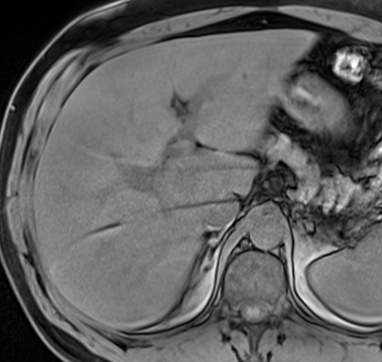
MRI of the liver with gadolinium, six axial images at one level of the liver.
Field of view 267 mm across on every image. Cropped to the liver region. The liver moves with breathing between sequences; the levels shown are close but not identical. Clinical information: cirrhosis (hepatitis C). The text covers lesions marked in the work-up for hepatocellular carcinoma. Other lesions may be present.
1. Unenhanced T1 fat-sat. A 19 mm lesion in segment 7 has nearly the same signal as the liver on pre-contrast T1.
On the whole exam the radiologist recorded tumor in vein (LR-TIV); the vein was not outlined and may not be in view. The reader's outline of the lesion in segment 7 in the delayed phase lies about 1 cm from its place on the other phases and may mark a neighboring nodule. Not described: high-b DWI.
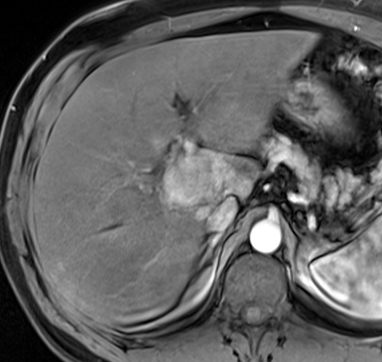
2. Arterial phase T1 with fat suppression. The lesion in segment 7 is hyperintense in the arterial phase.
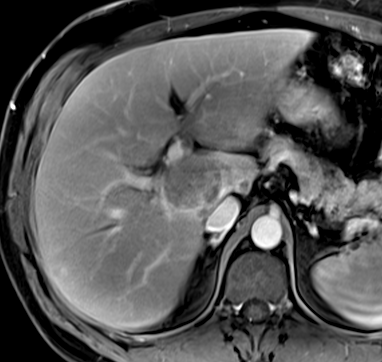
3. T1 fat-sat after contrast, portal venous phase. The lesion in segment 7 is about isointense to the liver in the portal venous phase and has an enhancing capsule.
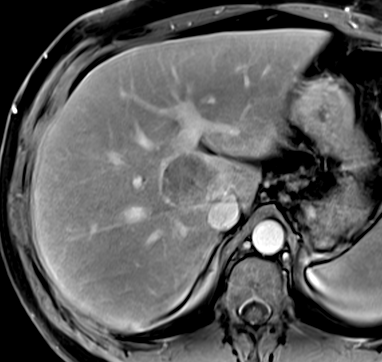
4. T1 fat-sat after contrast, delayed phase. The lesion in segment 7 is about isointense to the liver in the delayed phase.
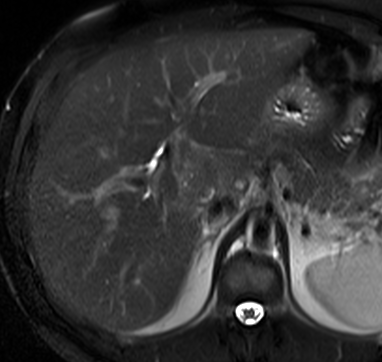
5. T2 with fat suppression. The lesion in segment 7 has no correlate on T2.
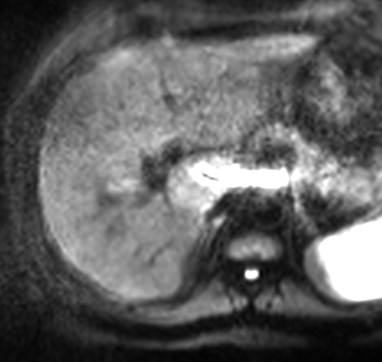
6. DWI at high b-value (b = 600 s/mm²).
Washout in the portal venous phase was recorded for this lesion and is subtle at most on these images. LI-RADS category LR-5 (definitely HCC). Biopsy: well differentiated hepatocellular carcinoma. A further 70 mm lesion in segment 1 is also in view (recorded as HCC).